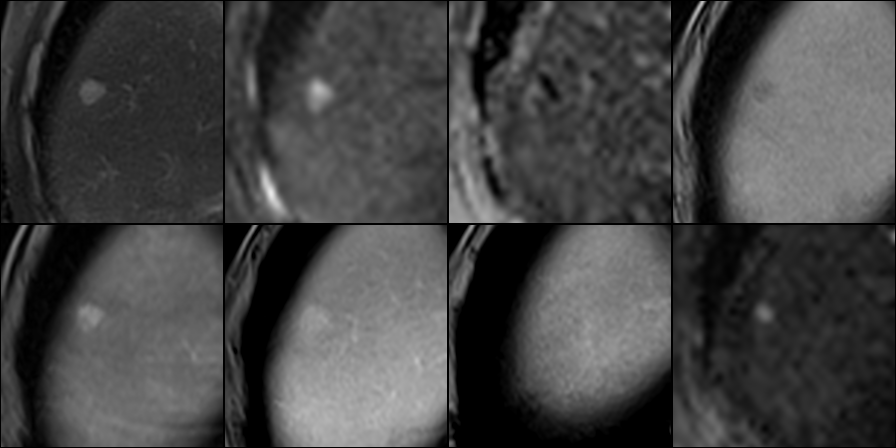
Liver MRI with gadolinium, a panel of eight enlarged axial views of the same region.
Tiles from left to right. Upper row: fat-suppressed T2; high-b DWI; ADC map; pre-contrast T1. Lower row: arterial phase; portal venous phase; delayed phase; low-b DWI.
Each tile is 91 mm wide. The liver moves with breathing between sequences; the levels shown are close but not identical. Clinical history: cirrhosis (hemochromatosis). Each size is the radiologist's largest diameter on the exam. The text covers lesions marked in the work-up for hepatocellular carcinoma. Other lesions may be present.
There is a 12 mm lesion in segment 7. It has high signal on T2. It is brighter than the liver on high b-value diffusion. It is visible on the ADC map. It is hypointense on pre-contrast T1. It enhances more than the liver in the arterial phase. It shows no washout in the portal venous phase and shows no capsule. It is not visible in the delayed phase.
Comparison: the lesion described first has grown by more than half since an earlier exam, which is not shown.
Major features: arterial phase hyperenhancement and threshold growth. LR-4, probably HCC. The major features alone would give LR-5; the radiologist chose one step lower. The radiologist's working diagnosis was a dysplastic nodule.